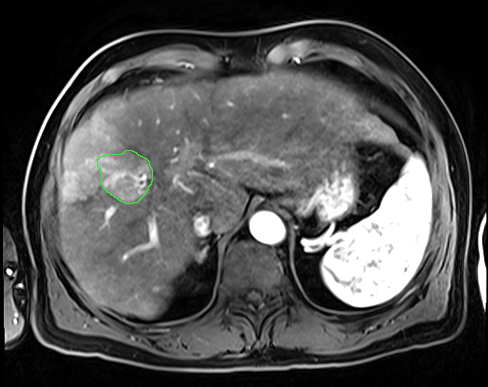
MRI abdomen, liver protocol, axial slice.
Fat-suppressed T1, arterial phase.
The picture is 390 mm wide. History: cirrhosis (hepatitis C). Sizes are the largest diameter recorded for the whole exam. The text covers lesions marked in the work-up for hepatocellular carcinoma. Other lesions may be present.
FINDINGS: There is a lesion of 70 mm in segment 8. It shows arterial phase hyperenhancement. This slice passes off its center.
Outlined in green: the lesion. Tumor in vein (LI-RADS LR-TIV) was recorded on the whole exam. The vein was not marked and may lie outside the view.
IMPRESSION: Recorded diagnosis: HCC.